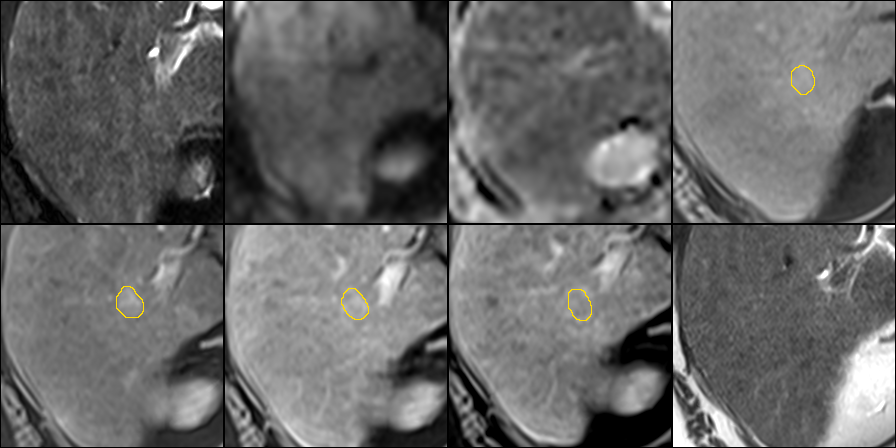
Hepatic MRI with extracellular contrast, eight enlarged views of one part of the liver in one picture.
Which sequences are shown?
Top row, left to right: fat-suppressed T2; high-b DWI; ADC map; pre-contrast T1. Bottom row: arterial phase; portal venous phase; delayed phase; T2 HASTE.
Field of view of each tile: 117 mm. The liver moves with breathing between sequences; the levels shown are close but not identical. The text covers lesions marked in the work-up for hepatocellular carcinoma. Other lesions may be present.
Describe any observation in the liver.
This image shows a 17 mm segment VI nodule. It is brighter than the liver on pre-contrast T1. It shows arterial phase hyperenhancement. It is about isointense to the liver in the portal venous phase. It is about isointense to the liver in the delayed phase and is bordered by an enhancing capsule. It cannot be told from the liver on T2, on high b-value diffusion or on the ADC map. The radiologist also recorded washout, which is at most subtle on these views. There is no restricted diffusion.
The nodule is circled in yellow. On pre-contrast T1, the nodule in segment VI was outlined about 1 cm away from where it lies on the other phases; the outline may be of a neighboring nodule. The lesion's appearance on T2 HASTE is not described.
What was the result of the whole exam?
17 mm nodule in segment VI. Major LI-RADS features recorded: arterial phase hyperenhancement, washout and an enhancing capsule. LI-RADS LR-5. Diagnosed as hepatocellular carcinoma on imaging.